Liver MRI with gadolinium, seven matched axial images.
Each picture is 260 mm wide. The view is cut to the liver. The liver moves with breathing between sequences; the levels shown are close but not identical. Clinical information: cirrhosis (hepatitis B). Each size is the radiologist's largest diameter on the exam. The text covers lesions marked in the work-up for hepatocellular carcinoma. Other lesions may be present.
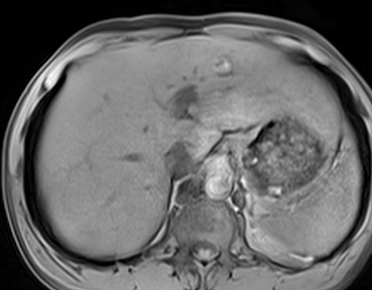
(1/7) Fat-suppressed T1 before contrast. A 1.8 cm segment 2 observation is slightly brighter than the liver on pre-contrast T1.
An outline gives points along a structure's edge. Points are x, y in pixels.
Outline of the observation: 217,57 227,57 231,59 232,71 229,74 217,73 213,67 213,62.
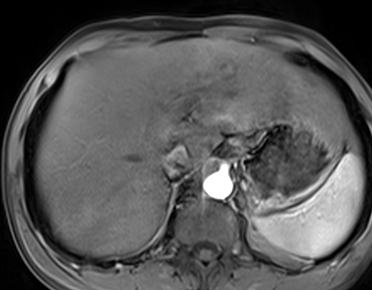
(2/7) Fat-suppressed T1, arterial phase. The observation is about isointense to the liver in the arterial phase. The outline of the observation runs through 222,58 230,58 236,67 236,72 229,78 223,78 218,74 217,63.
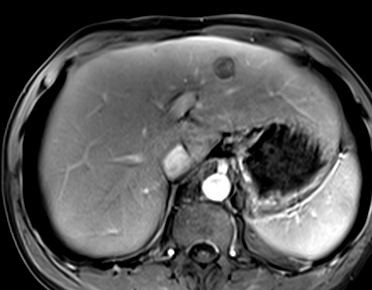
(3/7) Portal venous phase T1 with fat suppression. The observation shows washout in the portal venous phase. The outline of the observation runs through 224,56 231,58 235,67 235,72 231,77 220,77 214,72 215,61.
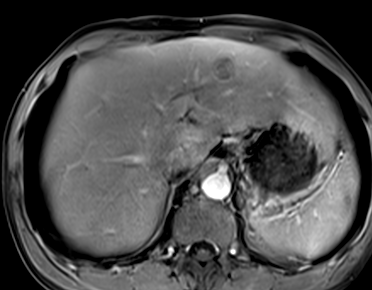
(4/7) Delayed phase T1 with fat suppression. The observation washes out in the delayed phase. Outline of the observation: 218,58 229,58 233,62 233,74 230,77 222,79 212,72 212,64.
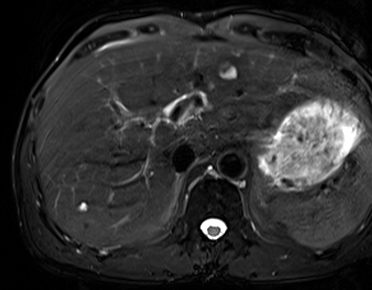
(5/7) T2 with fat suppression. The observation has high signal on T2. Outline of the observation: 225,61 233,63 237,69 238,75 234,79 226,80 219,75 218,68 220,64.
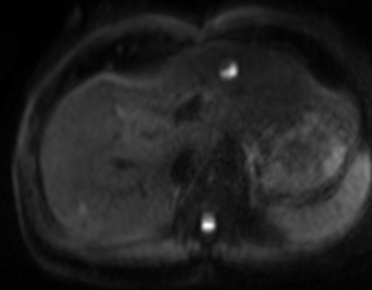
(6/7) DWI at high b-value (b = 600). The observation is much brighter than the liver on high b-value diffusion. The outline of the observation runs through 223,60 236,60 238,63 238,73 234,77 223,79 219,75 219,64.
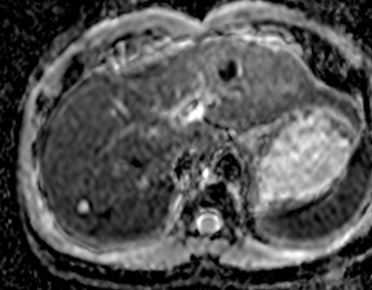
(7/7) Apparent diffusion coefficient map. The observation can be seen on the ADC map. Outline of the observation: 227,58 237,58 241,65 239,75 235,79 224,80 219,75 219,64.
Findings: An enhancing capsule was recorded for this lesion. Arterial phase hyperenhancement was recorded for this lesion but is not obvious on these images.
IMPRESSION: 1.8 cm segment 2 observation. Major features: arterial phase hyperenhancement, washout and an enhancing capsule. Also recorded: blood products in the lesion and necrosis. LR-5, definitely HCC. Diagnosed as hepatocellular carcinoma on imaging.